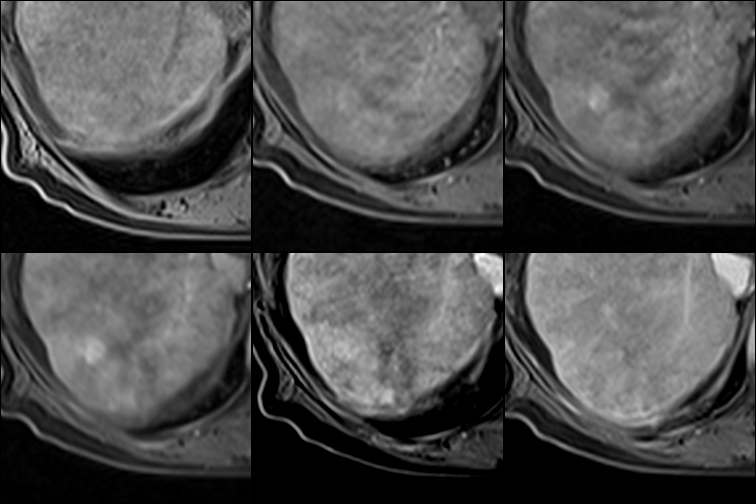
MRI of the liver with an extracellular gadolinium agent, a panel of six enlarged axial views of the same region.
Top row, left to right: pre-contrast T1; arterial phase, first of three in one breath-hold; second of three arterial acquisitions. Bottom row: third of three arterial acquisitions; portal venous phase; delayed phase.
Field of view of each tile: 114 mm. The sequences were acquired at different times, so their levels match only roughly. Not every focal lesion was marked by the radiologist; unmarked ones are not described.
A lesion of 1.3 cm in segment VII is seen. It enhances more than the liver in the arterial phase. It stays brighter than the liver in the portal venous phase (no washout) and has no enhancing capsule. It shows subtle washout in the delayed phase. It cannot be told from the liver on pre-contrast T1.
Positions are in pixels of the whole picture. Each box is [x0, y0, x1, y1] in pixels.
Position of the lesion on the third arterial phase tile: [84, 338, 106, 364]. LR-5, definitely HCC. Biopsy showed moderately differentiated hepatocellular carcinoma.